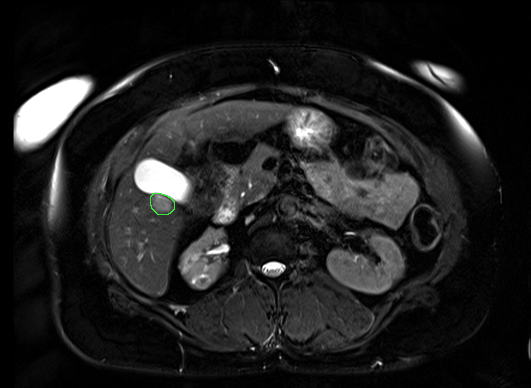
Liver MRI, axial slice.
Fat-suppressed T2.
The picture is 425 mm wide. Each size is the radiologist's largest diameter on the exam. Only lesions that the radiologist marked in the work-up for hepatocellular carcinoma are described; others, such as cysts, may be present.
Reading: A 1.8 cm lesion in segment 5 is seen. It is slightly brighter than the liver on T2.
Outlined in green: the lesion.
Conclusion: On the whole exam it was read as LI-RADS LR-5. HCC by imaging criteria.